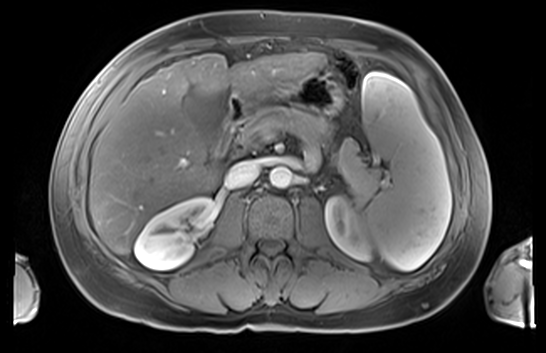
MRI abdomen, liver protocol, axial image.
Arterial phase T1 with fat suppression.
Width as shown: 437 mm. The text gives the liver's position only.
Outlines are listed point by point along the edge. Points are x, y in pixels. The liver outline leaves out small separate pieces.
Liver outline: (278, 52) (316, 52) (323, 56) (325, 63) (315, 73) (276, 93) (250, 102) (244, 110) (238, 113) (224, 115) (222, 113) (210, 112) (209, 123) (211, 125) (211, 135) (217, 143) (217, 160) (209, 179) (196, 192) (185, 197) (177, 204) (173, 204) (168, 209) (146, 222) (127, 251) (124, 253) (117, 253) (114, 251) (104, 237) (101, 227) (94, 217) (87, 200) (89, 155) (91, 153) (92, 143) (96, 138) (98, 131) (106, 123) (114, 108) (128, 89) (131, 88) (131, 85) (143, 76) (150, 74) (161, 66) (165, 66) (169, 62) (177, 62) (185, 57) (195, 54) (222, 54) (233, 61) (239, 57) (246, 57) (252, 54) (268, 56).